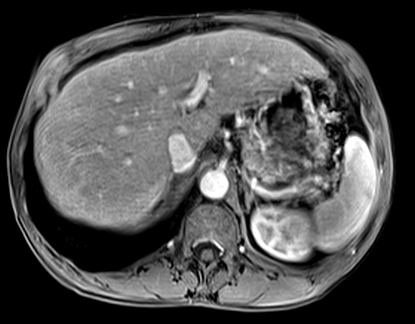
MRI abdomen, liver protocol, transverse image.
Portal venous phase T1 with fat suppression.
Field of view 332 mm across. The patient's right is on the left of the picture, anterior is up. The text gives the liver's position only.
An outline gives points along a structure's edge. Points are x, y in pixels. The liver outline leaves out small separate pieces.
Liver outline: 236,31 258,32 260,34 289,41 320,66 327,75 322,77 314,74 299,73 291,79 284,89 277,91 272,99 260,101 251,105 245,105 243,107 233,108 227,111 220,110 217,114 217,123 214,130 199,150 194,148 181,129 169,132 165,136 169,170 171,172 169,174 169,178 153,203 139,217 130,223 92,223 81,218 73,217 61,211 52,199 47,185 38,169 37,159 35,157 35,134 37,132 38,123 43,115 58,99 64,88 72,80 89,69 127,54 139,53 184,37 213,37 215,35.